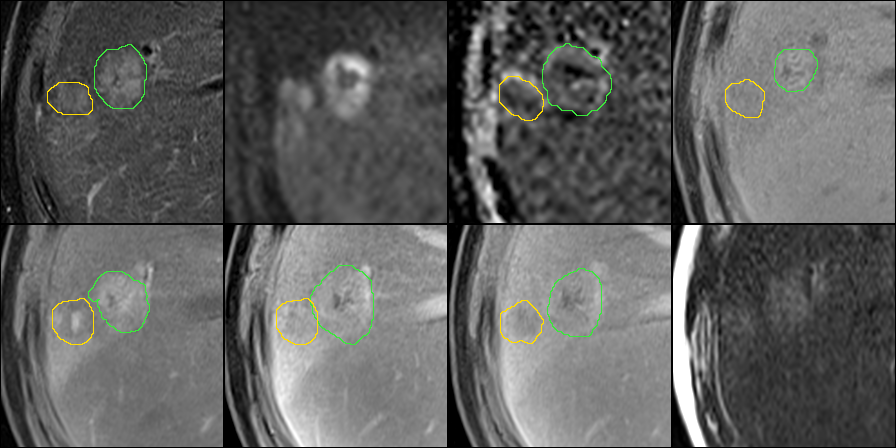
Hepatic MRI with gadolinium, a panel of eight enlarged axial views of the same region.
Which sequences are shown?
Top row, left to right: fat-suppressed T2; high-b DWI; ADC map; pre-contrast T1. Bottom row: arterial phase; portal venous phase; delayed phase; T2 HASTE.
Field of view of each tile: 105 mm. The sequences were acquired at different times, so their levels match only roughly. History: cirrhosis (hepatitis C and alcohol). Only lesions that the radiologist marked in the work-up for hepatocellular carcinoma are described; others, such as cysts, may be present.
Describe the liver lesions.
There is a nodule of 21 mm in segment 8. It is mildly hyperintense on T2. It is visible on the ADC map. It is about isointense to the liver on pre-contrast T1. It is brighter than the liver in the arterial phase. It shows subtle washout in the portal venous phase. It is darker than the liver in the delayed phase (washout). The radiologist also recorded an enhancing capsule.
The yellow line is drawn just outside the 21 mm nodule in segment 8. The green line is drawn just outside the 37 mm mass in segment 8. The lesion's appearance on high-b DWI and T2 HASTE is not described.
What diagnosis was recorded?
Nodule of 21 mm in segment 8. Major features: arterial phase hyperenhancement, washout and an enhancing capsule. LI-RADS LR-5. HCC by imaging criteria. Also in view: a mass of 37 mm in segment 8 (LR-5, biopsy-proven HCC).